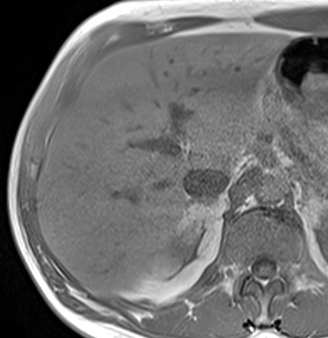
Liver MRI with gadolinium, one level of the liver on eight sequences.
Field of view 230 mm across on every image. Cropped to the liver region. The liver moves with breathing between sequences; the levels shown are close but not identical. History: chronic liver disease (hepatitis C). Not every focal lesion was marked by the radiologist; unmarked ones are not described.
1. T1 in-phase.
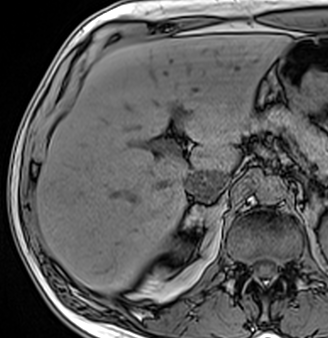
2. T1 out-of-phase.
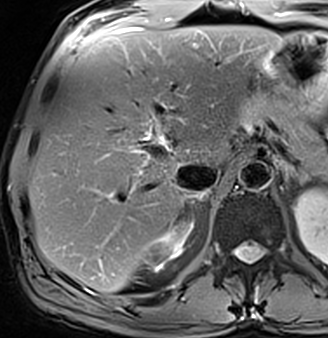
3. T2 fat-sat.
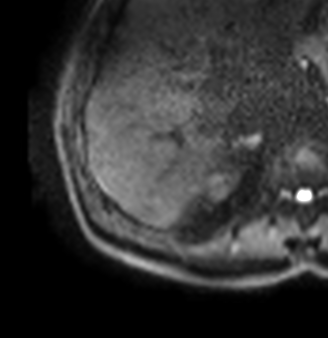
4. DWI at high b-value (b = 800).
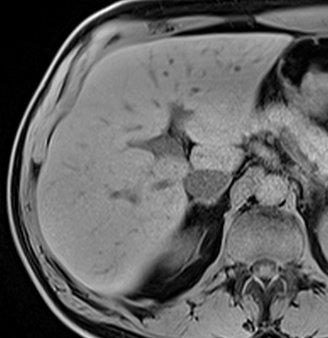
5. Unenhanced T1 fat-sat.
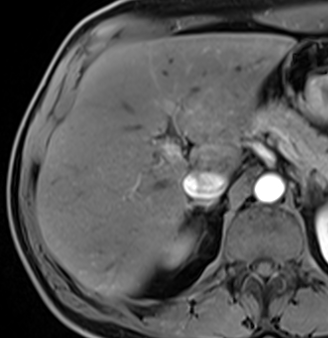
6. Arterial phase T1 with fat suppression.
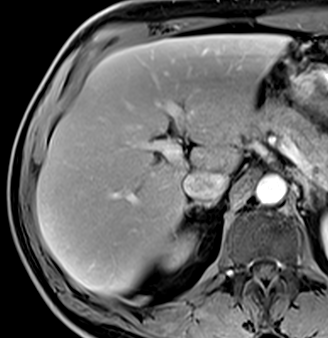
7. T1 fat-sat after contrast, portal venous phase.
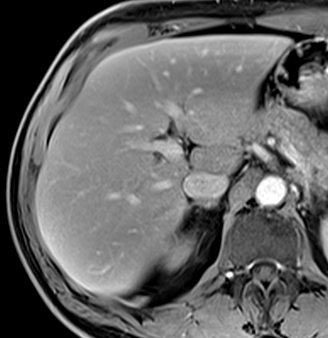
8. Delayed phase T1 with fat suppression.
No HCC was found on this exam.